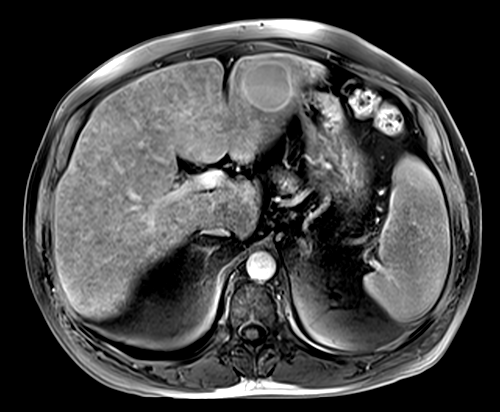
MRI of the liver, axial slice.
Delayed phase T1 with fat suppression.
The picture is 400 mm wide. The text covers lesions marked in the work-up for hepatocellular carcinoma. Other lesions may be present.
{"findings": "42 mm lesion in segment 3. It has nearly the same signal as the liver in the delayed phase and is bordered by an enhancing capsule. The radiologist also recorded washout in the delayed phase, which is at most subtle on this image.",
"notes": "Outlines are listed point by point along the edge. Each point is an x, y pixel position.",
"position": "Outline of the lesion: 275,61 286,65 289,70 289,98 278,109 265,110 251,103 246,98 243,92 243,77 248,71 262,63 271,63.", "impression": "With all sequences, the radiologist's category is LI-RADS LR-5. HCC by imaging criteria."}